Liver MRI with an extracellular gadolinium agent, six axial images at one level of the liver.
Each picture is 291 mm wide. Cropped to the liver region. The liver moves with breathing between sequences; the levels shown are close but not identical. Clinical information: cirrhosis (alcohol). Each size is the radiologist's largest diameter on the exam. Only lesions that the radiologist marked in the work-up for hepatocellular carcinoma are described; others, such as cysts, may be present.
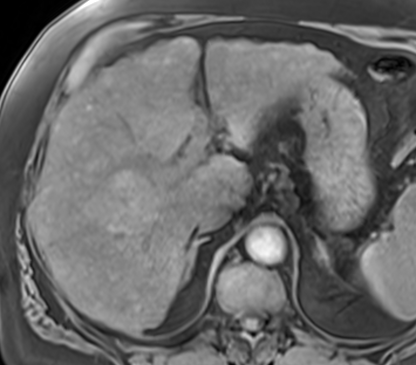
1. Unenhanced T1 fat-sat. The 11 mm lesion in segment 7 cannot be told from the liver on pre-contrast T1.
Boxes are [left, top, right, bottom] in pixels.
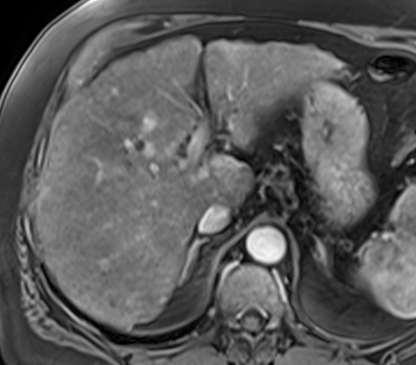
2. Arterial phase T1 with fat suppression. The lesion in segment 7 shows arterial phase hyperenhancement. The lesion in segment 7 lies within [98, 259, 109, 271].
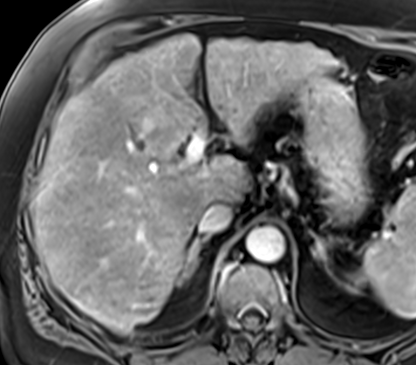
3. T1 fat-sat after contrast, portal venous phase. The lesion in segment 7 stays brighter than the liver in the portal venous phase (no washout) and shows no capsule. Position of the lesion in segment 7: [100, 259, 108, 269].
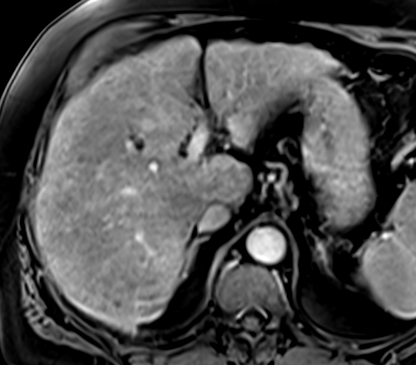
4. Delayed phase T1 with fat suppression. The lesion in segment 7 cannot be told from the liver in the delayed phase.
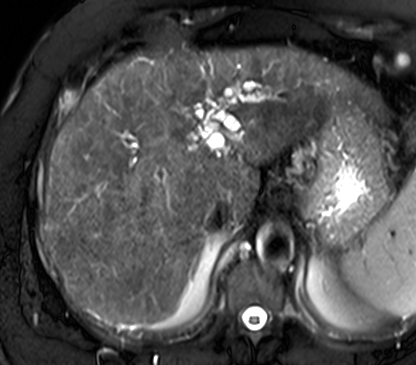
5. T2 fat-sat. The lesion in segment 7 cannot be told from the liver on T2.
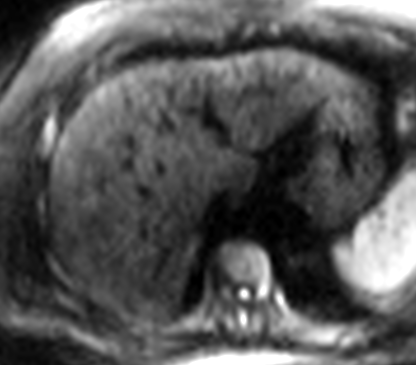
6. Diffusion-weighted, high b-value (b = 800). The lesion in segment 7 has no correlate on high b-value diffusion.
It is small, is seen only after contrast and enhances in the arterial phase without washout, which fits nodule-like arterial phase hyperenhancement (NAPH). Major features: arterial phase hyperenhancement. LI-RADS category LR-3 (intermediate probability of malignancy). The radiologist's working diagnosis was a dysplastic nodule. Also in view: a 14 mm lesion in segment 5 (LR-5, HCC by imaging). A further 15 mm lesion in segment 4 is also in view (LR-4, presumed dysplastic nodule).